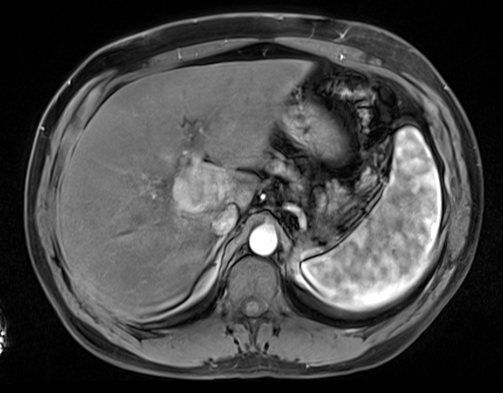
Liver MRI, transverse image.
Fat-suppressed T1, arterial phase.
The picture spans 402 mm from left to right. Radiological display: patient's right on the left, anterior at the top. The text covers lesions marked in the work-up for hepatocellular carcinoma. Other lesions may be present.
There is a lesion of 7.0 cm in segment 1. It enhances more than the liver in the arterial phase.
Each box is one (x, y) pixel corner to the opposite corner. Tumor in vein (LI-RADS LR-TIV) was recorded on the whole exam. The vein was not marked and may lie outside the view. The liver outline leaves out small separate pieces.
Position of the lesion: (174, 163) to (250, 214). Recorded as hepatocellular carcinoma.
The liver lies within (60, 62) to (308, 310).